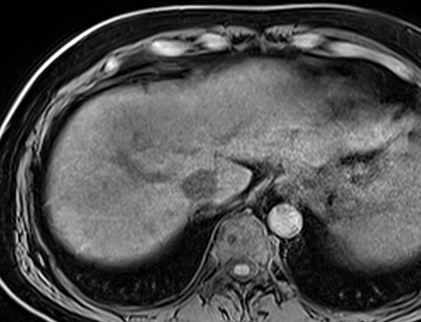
Hepatic MRI with extracellular contrast, six matched axial images.
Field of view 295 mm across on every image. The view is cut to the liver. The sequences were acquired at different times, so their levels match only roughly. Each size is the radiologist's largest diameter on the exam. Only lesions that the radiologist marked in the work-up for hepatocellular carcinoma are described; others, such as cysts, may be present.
Image 1: Pre-contrast T1 with fat suppression. A 37 mm observation in segment 2 has nearly the same signal as the liver on pre-contrast T1.
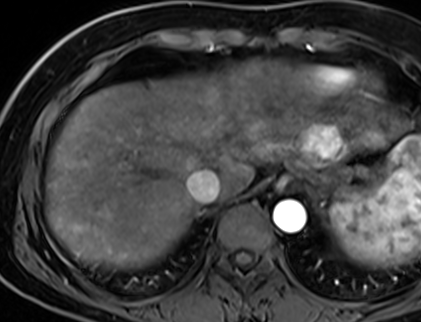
Image 2: T1 fat-sat after contrast, arterial phase. The observation enhances more than the liver in the arterial phase.
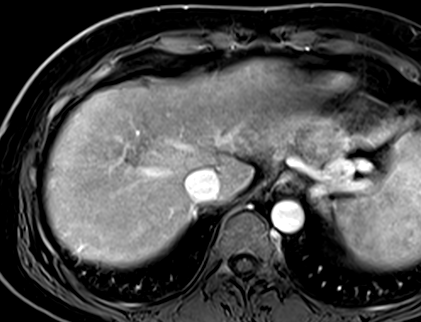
Image 3: T1 fat-sat after contrast, portal venous phase. The observation is brighter than the liver in the portal venous phase and shows no capsule.
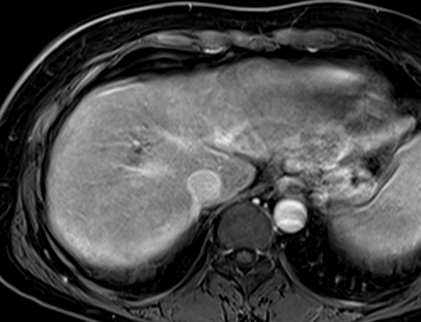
Image 4: Fat-suppressed T1, delayed phase. The observation has nearly the same signal as the liver in the delayed phase.
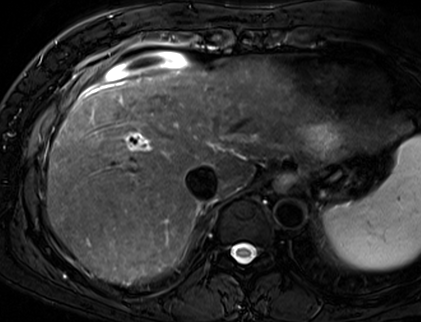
Image 5: Fat-suppressed T2. The observation is brighter than the liver on T2.
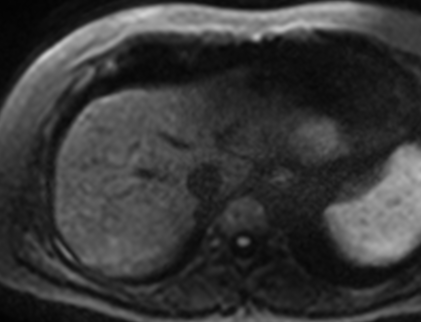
Image 6: Diffusion-weighted, high b-value, b800. The observation has high signal on high b-value diffusion.
FINDINGS: The radiologist also recorded washout, which is at most subtle on these images.
Impression: 37 mm segment 2 observation. Major LI-RADS features recorded: arterial phase hyperenhancement and washout. LI-RADS category LR-5 (definitely HCC). Diagnosed as hepatocellular carcinoma on imaging.